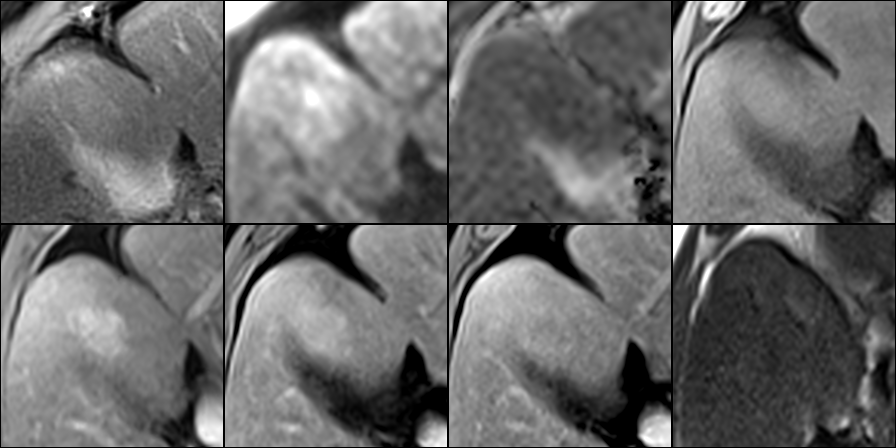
MRI of the liver with extracellular contrast, a panel of eight enlarged axial views of the same region.
Top row, left to right: fat-suppressed T2; high-b DWI; ADC map; pre-contrast T1. Bottom row: arterial phase; portal venous phase; delayed phase; T2 HASTE.
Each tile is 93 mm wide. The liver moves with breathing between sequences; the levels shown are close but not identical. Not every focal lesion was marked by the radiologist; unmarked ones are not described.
Findings: There is a 32 mm segment 4 lesion. It is mildly hyperintense on T2. It is slightly brighter than the liver on high b-value diffusion. It is dark on the ADC map. It is visible on pre-contrast T1. It enhances more than the liver in the arterial phase. It remains hyperintense to the liver in the portal venous phase without washout. It has nearly the same signal as the liver in the delayed phase and is bordered by an enhancing capsule. The radiologist also recorded washout in the delayed phase, which is at most subtle on these views.
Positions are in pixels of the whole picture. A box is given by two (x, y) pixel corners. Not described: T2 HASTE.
On the arterial phase tile, the lesion lies within (70, 310)-(126, 365).
Summary: Lesion of 32 mm in segment 4. LI-RADS category LR-5 (definitely HCC). Diagnosed as hepatocellular carcinoma on imaging.